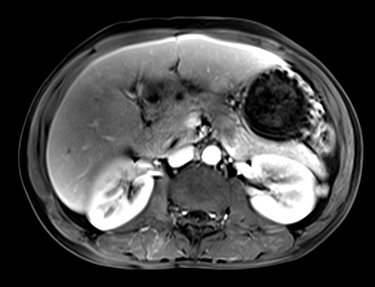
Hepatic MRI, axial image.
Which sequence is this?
T1 fat-sat after contrast, portal venous phase.
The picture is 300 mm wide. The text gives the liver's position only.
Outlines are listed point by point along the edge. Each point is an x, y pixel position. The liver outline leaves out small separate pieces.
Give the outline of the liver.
The outline of the liver runs through (176, 37) (205, 37) (211, 40) (222, 40) (246, 47) (255, 47) (266, 52) (270, 56) (283, 57) (287, 65) (283, 67) (267, 68) (263, 71) (259, 71) (251, 77) (236, 83) (229, 89) (219, 88) (207, 82) (198, 82) (196, 80) (186, 80) (173, 85) (168, 90) (177, 98) (181, 106) (184, 108) (183, 111) (189, 122) (183, 141) (175, 150) (174, 154) (170, 157) (160, 157) (140, 151) (131, 151) (129, 153) (118, 154) (107, 159) (95, 175) (85, 204) (77, 211) (74, 211) (63, 203) (47, 184) (46, 148) (50, 125) (58, 111) (58, 108) (75, 82) (75, 76) (96, 59) (114, 53) (117, 50) (132, 47) (156, 38).